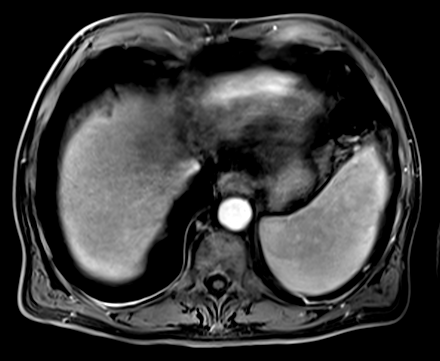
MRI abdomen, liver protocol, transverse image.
Portal venous phase T1 with fat suppression.
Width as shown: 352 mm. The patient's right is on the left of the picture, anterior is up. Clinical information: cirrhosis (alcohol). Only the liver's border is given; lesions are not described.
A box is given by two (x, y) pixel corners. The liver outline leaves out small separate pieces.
The liver lies within (72, 90)-(159, 236).